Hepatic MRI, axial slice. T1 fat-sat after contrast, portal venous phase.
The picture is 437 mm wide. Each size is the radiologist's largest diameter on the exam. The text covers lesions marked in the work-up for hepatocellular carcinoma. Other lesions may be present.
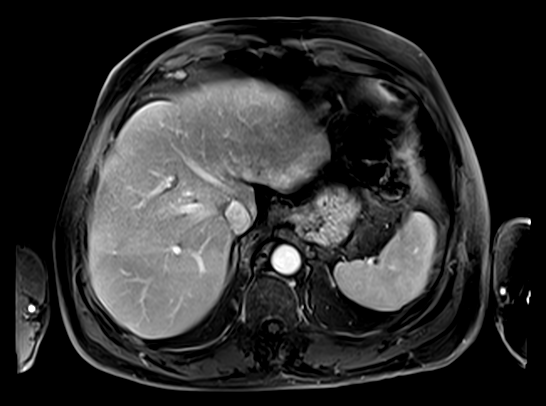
Summary: No HCC was found on this exam. The liver is cirrhotic.